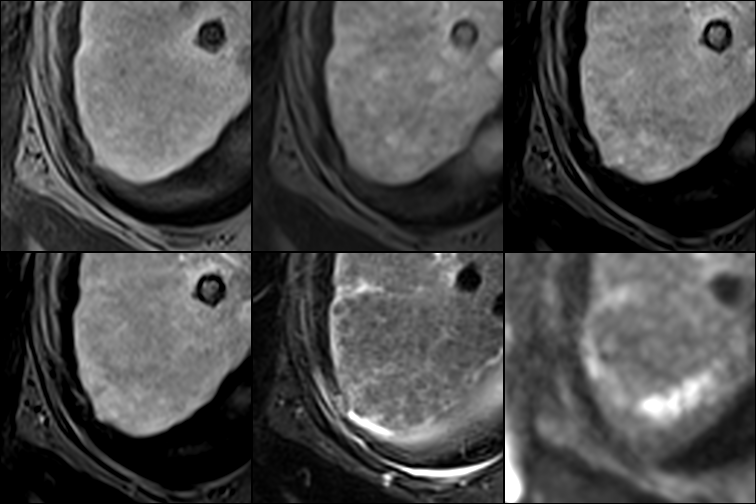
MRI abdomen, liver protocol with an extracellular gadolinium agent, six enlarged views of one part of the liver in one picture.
Top row, left to right: pre-contrast T1; arterial phase; portal venous phase. Bottom row: delayed phase; fat-suppressed T2; high-b DWI.
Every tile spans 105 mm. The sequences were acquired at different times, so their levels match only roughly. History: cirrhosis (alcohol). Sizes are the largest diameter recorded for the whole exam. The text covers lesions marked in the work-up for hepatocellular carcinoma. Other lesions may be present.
Description: There is an 11 mm nodule in segment VIII. It enhances more than the liver in the arterial phase. It remains hyperintense to the liver in the portal venous phase without washout and has no enhancing capsule. It does not wash out in the delayed phase. It is not visible on pre-contrast T1, on T2 or on high b-value diffusion. Seen only after contrast and without washout or capsule, it fits nodule-like arterial phase hyperenhancement (NAPH). It is cut away from its widest part on these views.
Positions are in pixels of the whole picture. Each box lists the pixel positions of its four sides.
On the arterial phase tile, the nodule lies within left=386, top=134, right=398, bottom=146. Position of the nodule on the portal venous phase tile: left=639, top=133, right=655, bottom=143.
Conclusion: 11 mm nodule in segment VIII. Major features: arterial phase hyperenhancement. LI-RADS LR-3. The radiologist's working diagnosis was a dysplastic nodule.